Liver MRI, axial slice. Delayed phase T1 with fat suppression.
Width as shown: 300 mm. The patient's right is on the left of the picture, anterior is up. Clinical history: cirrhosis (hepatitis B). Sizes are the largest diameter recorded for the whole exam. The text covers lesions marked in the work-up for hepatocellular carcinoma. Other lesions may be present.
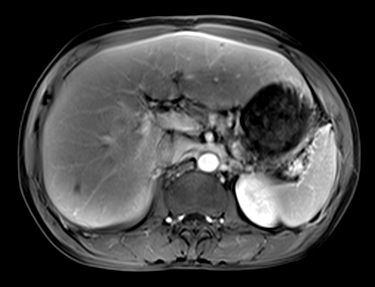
FINDINGS: This image shows a 1.4 cm segment 5 lesion. It is darker than the liver in the delayed phase (washout).
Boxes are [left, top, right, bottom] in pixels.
Bounding box of the lesion: [114, 117, 126, 128].